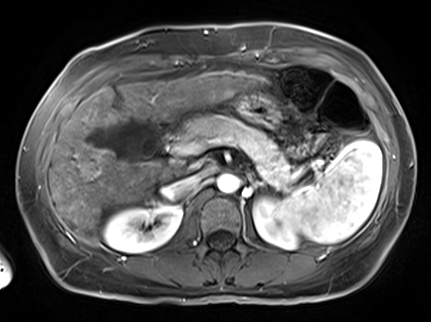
Hepatic MRI, axial image.
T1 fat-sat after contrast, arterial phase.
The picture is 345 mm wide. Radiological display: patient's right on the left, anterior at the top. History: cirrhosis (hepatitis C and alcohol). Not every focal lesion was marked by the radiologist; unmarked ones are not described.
- Findings: A 16 mm nodule in segment 5 is seen. It is brighter than the liver in the arterial phase.
- Impression: On the whole exam it was read as LR-3 (intermediate probability of malignancy). The radiologist's working diagnosis was a dysplastic nodule.